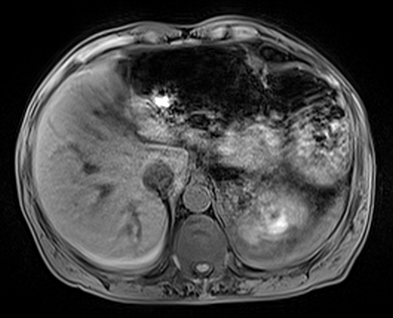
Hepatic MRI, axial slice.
Fat-suppressed T1 before contrast.
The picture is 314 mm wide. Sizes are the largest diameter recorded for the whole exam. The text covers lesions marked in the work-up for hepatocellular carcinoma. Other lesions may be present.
No hepatocellular carcinoma was diagnosed in this patient. Chronic liver disease without cirrhosis.